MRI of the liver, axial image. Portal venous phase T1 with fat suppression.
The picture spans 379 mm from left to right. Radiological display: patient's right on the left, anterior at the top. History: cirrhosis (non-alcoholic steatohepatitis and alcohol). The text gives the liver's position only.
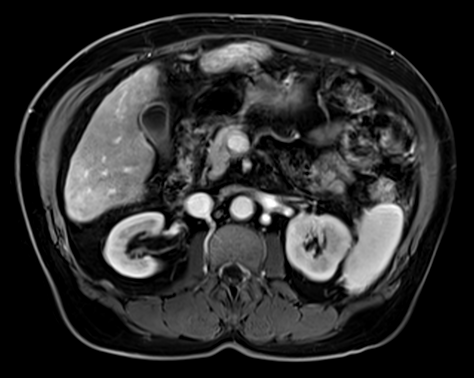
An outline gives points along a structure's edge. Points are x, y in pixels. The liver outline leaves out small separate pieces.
The liver's border passes through 150,68 155,68 154,90 156,95 147,98 134,114 134,124 141,137 141,143 150,153 147,172 141,181 141,189 135,196 125,201 104,205 89,217 76,217 68,204 68,178 69,172 83,144 84,138 108,99 121,86. Another part of it: 246,44 256,47 264,52 262,54 246,54 241,57 235,57 229,60 224,67 216,69 206,68 201,60 233,47 244,46.